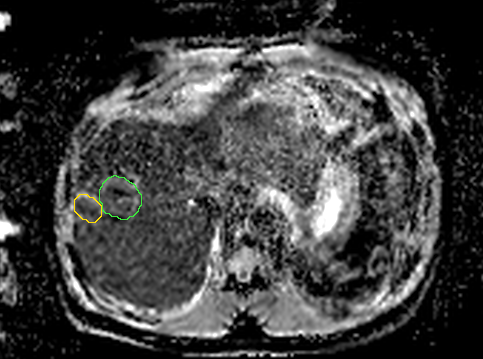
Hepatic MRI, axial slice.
ADC map.
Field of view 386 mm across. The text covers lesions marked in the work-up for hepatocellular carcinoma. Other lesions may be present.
FINDINGS: A lesion of 21 mm in segment 8 is seen. It can be seen on the ADC map. This image shows a lesion of 37 mm in segment 8. It is visible on the ADC map.
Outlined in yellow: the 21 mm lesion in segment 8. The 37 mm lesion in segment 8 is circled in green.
Summary: Whole exam. The 21 mm lesion in segment 8: LR-5, HCC by imaging. The 37 mm lesion in segment 8: LR-5, biopsy-proven HCC.